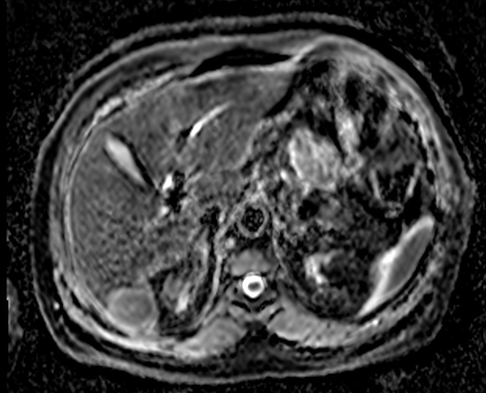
MRI of the liver, transverse image.
ADC map.
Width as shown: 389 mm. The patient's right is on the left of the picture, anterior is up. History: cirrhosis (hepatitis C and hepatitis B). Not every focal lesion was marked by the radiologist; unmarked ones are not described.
Description: A mass of 50 mm in segments 6 and 7 is seen. It is visible on the ADC map. This image shows a 14 mm nodule in segment 1. It has a lower ADC than the liver.
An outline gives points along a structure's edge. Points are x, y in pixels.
Outline of the mass in segments 6 and 7: (120, 289) (136, 289) (151, 296) (151, 304) (153, 306) (153, 321) (149, 326) (144, 329) (132, 331) (124, 327) (119, 327) (111, 321) (110, 302) (113, 296). Outline of the nodule in segment 1: (225, 171) (233, 172) (238, 177) (237, 179) (224, 179).
IMPRESSION: Whole exam. The mass in segments 6 and 7: LR-5, HCC by imaging. The nodule in segment 1: LR-5, HCC by imaging.